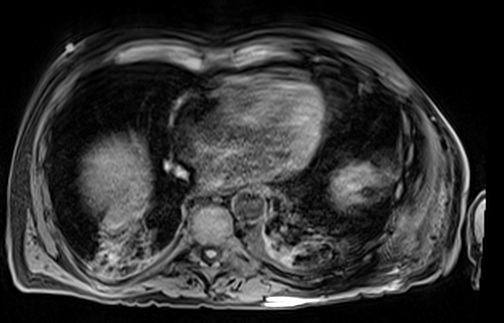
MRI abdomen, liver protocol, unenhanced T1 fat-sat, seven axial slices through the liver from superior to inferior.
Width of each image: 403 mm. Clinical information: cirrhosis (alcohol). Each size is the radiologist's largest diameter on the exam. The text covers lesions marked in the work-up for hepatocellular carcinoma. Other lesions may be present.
1.
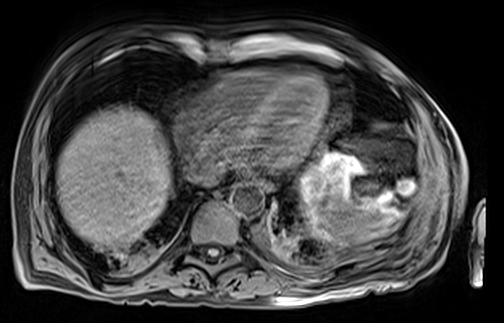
2.
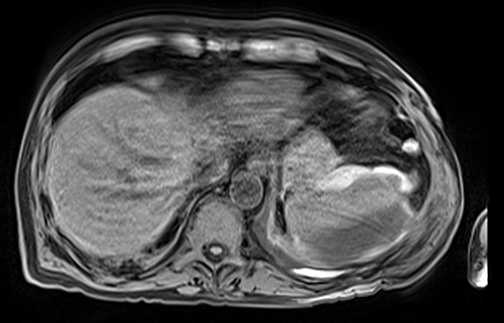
3.
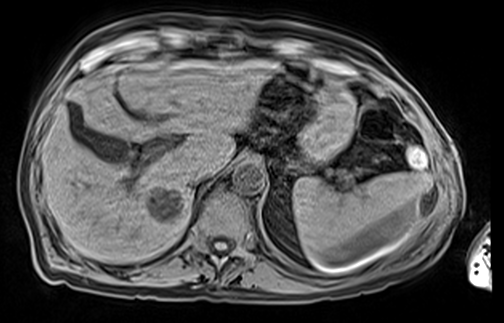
4. An observation of 35 mm in segment 7 is hypointense on pre-contrast T1.
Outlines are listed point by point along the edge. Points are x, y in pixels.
Outline of the observation: 158,183 167,183 174,186 179,190 184,198 184,214 182,219 176,225 158,224 146,217 140,211 140,204 145,194.
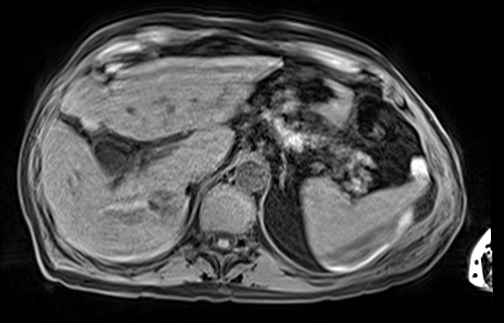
5. The observation is seen again. Outline of the observation: 166,191 174,191 182,199 182,212 180,218 168,225 154,222 150,217 148,209 150,196 154,193 164,193.
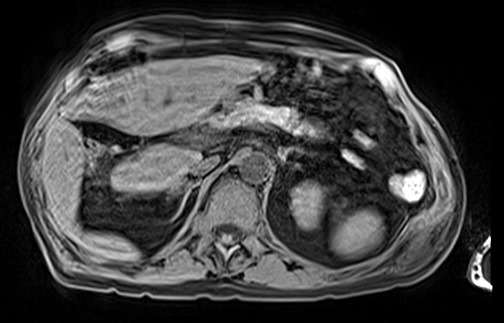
6.
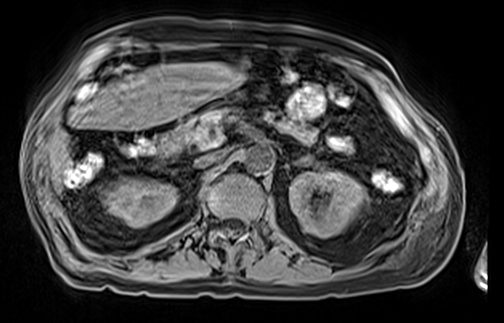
7.
Conclusion: One lesion marked on this exam: 35 mm segment 7 observation, LR-5, biopsy-proven HCC. The radiologist recorded moderate cirrhotic distortion.